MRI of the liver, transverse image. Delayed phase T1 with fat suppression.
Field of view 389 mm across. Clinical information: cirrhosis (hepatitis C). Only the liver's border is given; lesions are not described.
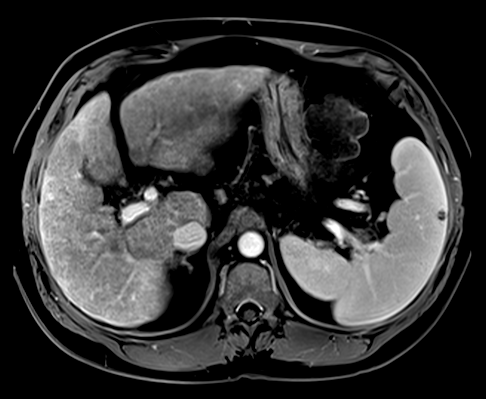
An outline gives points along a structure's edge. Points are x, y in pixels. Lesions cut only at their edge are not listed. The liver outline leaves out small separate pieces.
The outline of the liver runs through (241, 64) (257, 64) (263, 67) (267, 79) (224, 132) (214, 162) (202, 177) (165, 177) (139, 171) (129, 163) (130, 160) (121, 144) (120, 137) (116, 136) (117, 151) (123, 168) (123, 177) (116, 187) (123, 197) (147, 185) (166, 185) (170, 188) (180, 187) (183, 190) (193, 190) (208, 208) (208, 223) (199, 246) (183, 254) (178, 260) (171, 298) (163, 312) (135, 322) (104, 321) (92, 318) (71, 296) (50, 263) (44, 239) (43, 213) (40, 204) (41, 181) (63, 131) (91, 102) (103, 94) (108, 101) (108, 121) (113, 134) (116, 136) (118, 134) (117, 119) (121, 110) (121, 101) (145, 82) (170, 70) (182, 67).